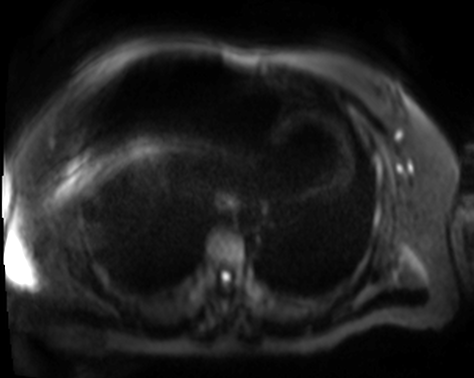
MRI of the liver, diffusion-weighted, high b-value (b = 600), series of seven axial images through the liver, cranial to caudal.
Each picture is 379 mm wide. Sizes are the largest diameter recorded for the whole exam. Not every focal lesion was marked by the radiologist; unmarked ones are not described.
Image 1
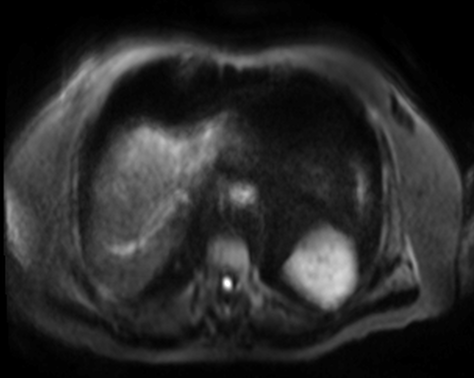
Image 2
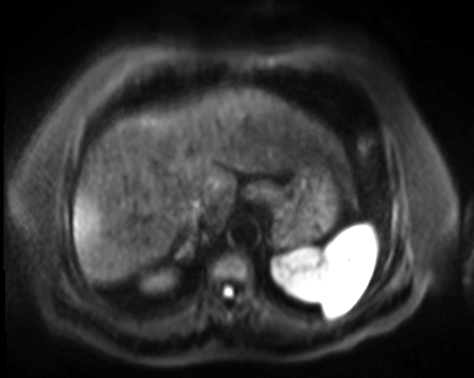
Image 3: A lesion of 6.3 cm in segments 5, 6, 7 and 8 has high signal on high b-value diffusion.
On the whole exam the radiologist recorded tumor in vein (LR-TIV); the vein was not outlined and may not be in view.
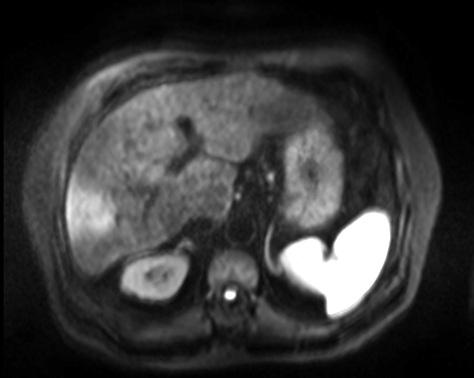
Image 4: The lesion is seen again.
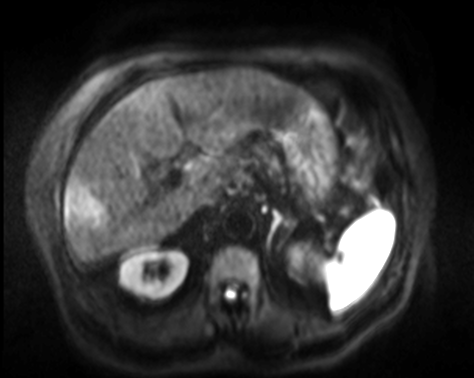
Image 5: The lesion is seen again.
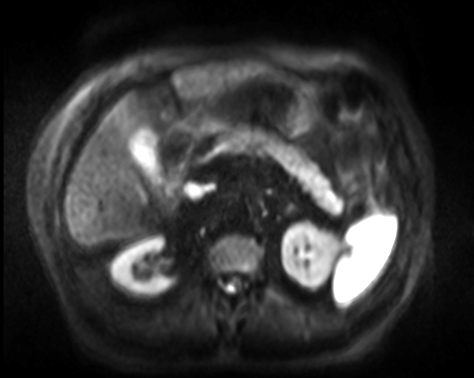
Image 6
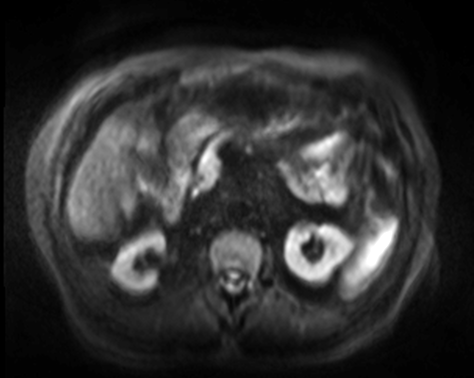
Image 7
Marked on the whole exam (one): lesion of 6.3 cm in segments 5, 6, 7 and 8, biopsy-proven HCC. The liver is cirrhotic. The radiologist recorded extensive cirrhotic distortion, a nodular contour and varices as a sign of portal hypertension.